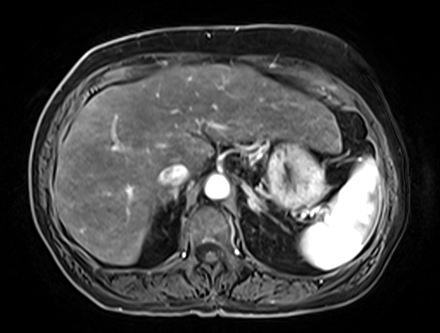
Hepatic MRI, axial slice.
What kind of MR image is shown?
Fat-suppressed T1, arterial phase.
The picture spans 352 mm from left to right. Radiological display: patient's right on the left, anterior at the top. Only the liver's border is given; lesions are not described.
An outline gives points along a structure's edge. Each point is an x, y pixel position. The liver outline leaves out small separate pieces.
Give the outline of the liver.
The outline of the liver runs through 186,67 235,68 242,70 273,84 299,102 323,109 330,116 337,128 338,149 329,149 299,136 271,136 265,132 255,136 239,139 222,138 210,135 206,130 207,124 204,123 200,127 201,132 199,134 189,131 188,135 208,144 212,150 211,153 195,169 187,161 177,161 169,163 158,174 155,183 163,187 163,190 157,196 157,205 150,215 149,222 140,234 138,252 134,261 129,263 115,263 102,259 87,250 68,230 59,206 61,164 70,136 73,133 76,123 84,112 109,93 121,88 148,82 164,73 177,71.